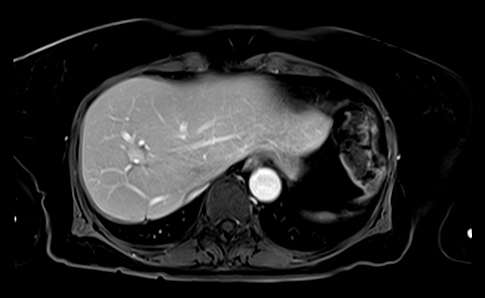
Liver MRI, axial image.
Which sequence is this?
Fat-suppressed T1, portal venous phase.
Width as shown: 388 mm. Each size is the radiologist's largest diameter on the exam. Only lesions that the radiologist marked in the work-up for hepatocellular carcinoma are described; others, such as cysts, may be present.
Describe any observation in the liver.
No hepatocellular carcinoma was diagnosed in this patient. No cirrhosis was recorded.